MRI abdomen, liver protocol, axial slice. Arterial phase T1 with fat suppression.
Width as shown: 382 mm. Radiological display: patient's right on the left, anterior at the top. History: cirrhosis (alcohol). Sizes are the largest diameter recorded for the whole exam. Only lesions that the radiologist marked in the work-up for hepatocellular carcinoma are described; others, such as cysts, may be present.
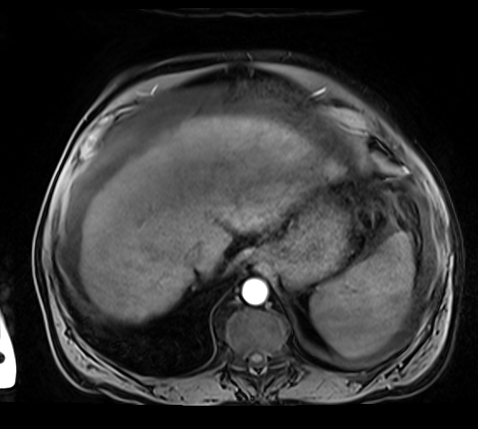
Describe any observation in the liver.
A 15 mm nodule in segment 7 is seen. It is hyperintense in the arterial phase.
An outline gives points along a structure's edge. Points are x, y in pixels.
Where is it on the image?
The outline of the nodule runs through 138,252 146,252 149,255 149,260 152,262 151,267 145,267 141,264 133,264 133,256.
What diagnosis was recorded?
With all sequences, the radiologist's category is LI-RADS LR-5. Tissue diagnosis: moderately differentiated HCC.